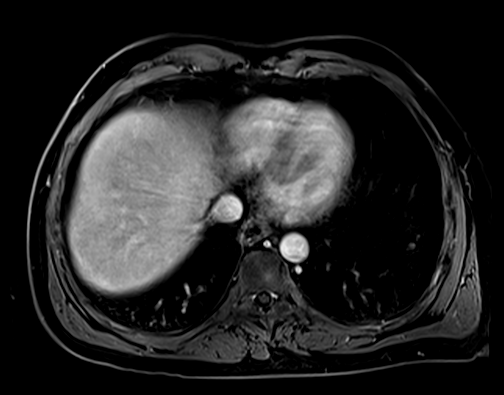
Liver MRI, axial image.
T1 fat-sat after contrast, delayed phase.
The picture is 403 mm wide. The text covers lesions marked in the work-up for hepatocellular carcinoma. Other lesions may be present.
This patient had no HCC. The liver is cirrhotic.